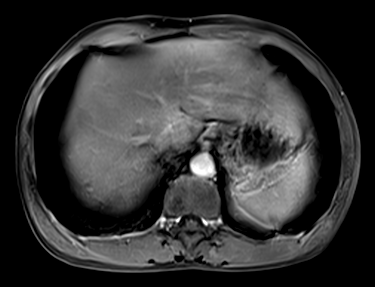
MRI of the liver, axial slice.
Fat-suppressed T1, delayed phase.
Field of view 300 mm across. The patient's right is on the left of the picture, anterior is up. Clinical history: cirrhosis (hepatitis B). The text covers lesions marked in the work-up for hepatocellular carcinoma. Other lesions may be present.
{"findings": "A nodule of 10 mm in segment 7 is seen. It is darker than the liver in the delayed phase (washout).", "impression": "With all sequences, the radiologist's category is LI-RADS LR-5. HCC by imaging criteria."}